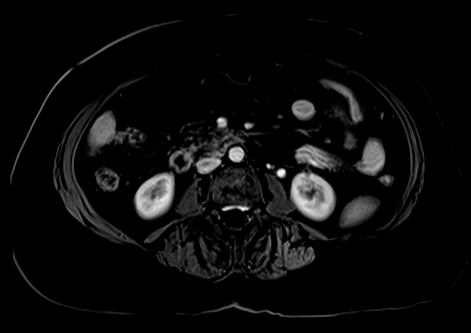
Hepatic MRI, axial image.
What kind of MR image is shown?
Portal venous phase T1 with fat suppression.
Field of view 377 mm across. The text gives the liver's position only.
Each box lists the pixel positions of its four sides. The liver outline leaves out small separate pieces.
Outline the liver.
Bounding box of the liver: left=90, top=114, right=114, bottom=145.